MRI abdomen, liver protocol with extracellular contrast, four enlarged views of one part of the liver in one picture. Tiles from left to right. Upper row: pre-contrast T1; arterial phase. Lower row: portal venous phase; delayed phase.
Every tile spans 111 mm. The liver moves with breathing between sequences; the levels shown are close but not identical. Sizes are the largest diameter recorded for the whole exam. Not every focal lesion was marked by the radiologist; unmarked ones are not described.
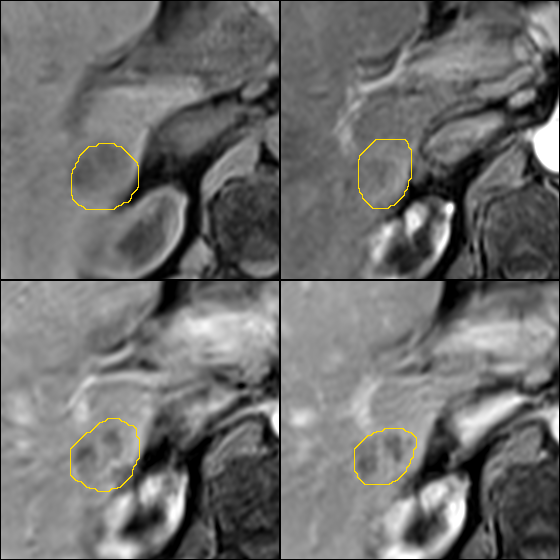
Description: This image shows a 30 mm mass in segment VII. It has low signal on pre-contrast T1. It is hyperenhancing in the arterial phase. It is darker than the liver in the portal venous phase (washout). It is darker than the liver in the delayed phase (washout).
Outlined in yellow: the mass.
IMPRESSION: 30 mm mass in segment VII. Further features on the exam: fat in the lesion. LR-5, definitely HCC. Biopsy: well differentiated hepatocellular carcinoma.